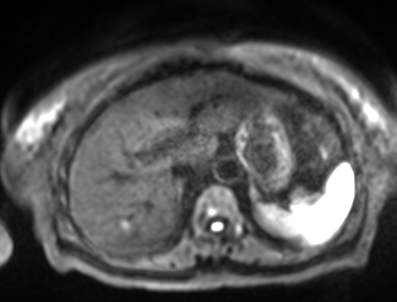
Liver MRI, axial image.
DWI at high b-value (b = 800).
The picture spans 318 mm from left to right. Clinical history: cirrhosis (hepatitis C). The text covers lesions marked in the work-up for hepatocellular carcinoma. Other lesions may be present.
{"findings": "This image shows a 14 mm segment 6 nodule. It is brighter than the liver on high b-value diffusion. This slice passes off its center.",
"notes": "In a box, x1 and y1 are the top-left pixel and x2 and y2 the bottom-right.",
"position": "The nodule lies within x1=121 y1=220 x2=128 y2=228.", "impression": "On the whole exam it was read as LR-M (probably or definitely malignant, not specific for HCC). Tissue diagnosis: moderately differentiated HCC."}